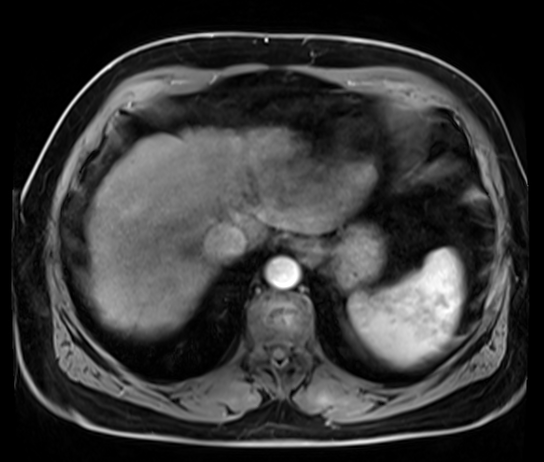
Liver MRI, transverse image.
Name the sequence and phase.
T1 fat-sat after contrast, arterial phase.
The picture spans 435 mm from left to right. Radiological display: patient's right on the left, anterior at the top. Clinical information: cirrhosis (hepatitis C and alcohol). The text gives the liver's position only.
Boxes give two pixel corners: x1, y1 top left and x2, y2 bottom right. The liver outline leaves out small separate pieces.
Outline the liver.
The liver lies within x1=93 y1=132 x2=374 y2=333.